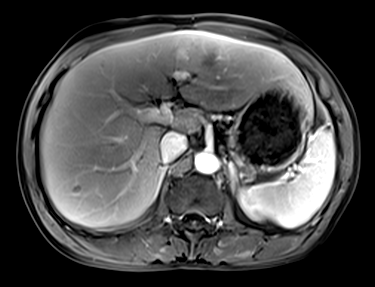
Liver MRI, axial slice.
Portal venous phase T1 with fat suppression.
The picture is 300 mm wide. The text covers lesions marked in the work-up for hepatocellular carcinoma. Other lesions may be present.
There is a 12 mm segment 2 lesion. It is brighter than the liver in the portal venous phase and has no enhancing capsule. The radiologist also recorded washout in the portal venous phase, which is hard to see on this image.
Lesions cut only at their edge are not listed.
Reading of the full exam: LR-5, definitely HCC. Diagnosed as hepatocellular carcinoma on imaging.